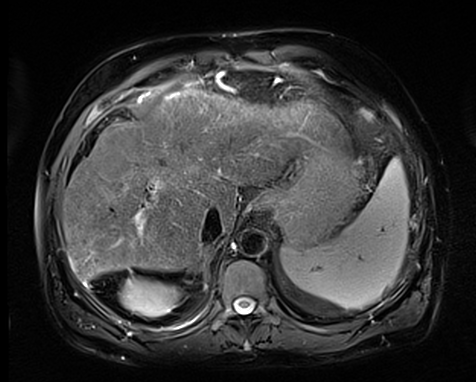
MRI of the liver, axial image.
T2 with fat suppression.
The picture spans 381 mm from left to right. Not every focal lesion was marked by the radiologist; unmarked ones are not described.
FINDINGS: There is a 2.8 cm lesion in segment VIII. It has nearly the same signal as the liver on T2.
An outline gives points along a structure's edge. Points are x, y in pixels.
Outline of the lesion: 114,151 120,151 125,156 125,158 130,163 130,168 123,175 112,178 103,171 103,161 108,154.
Conclusion: With all sequences, the radiologist's category is LR-5 (definitely HCC). Diagnosed as hepatocellular carcinoma on imaging.